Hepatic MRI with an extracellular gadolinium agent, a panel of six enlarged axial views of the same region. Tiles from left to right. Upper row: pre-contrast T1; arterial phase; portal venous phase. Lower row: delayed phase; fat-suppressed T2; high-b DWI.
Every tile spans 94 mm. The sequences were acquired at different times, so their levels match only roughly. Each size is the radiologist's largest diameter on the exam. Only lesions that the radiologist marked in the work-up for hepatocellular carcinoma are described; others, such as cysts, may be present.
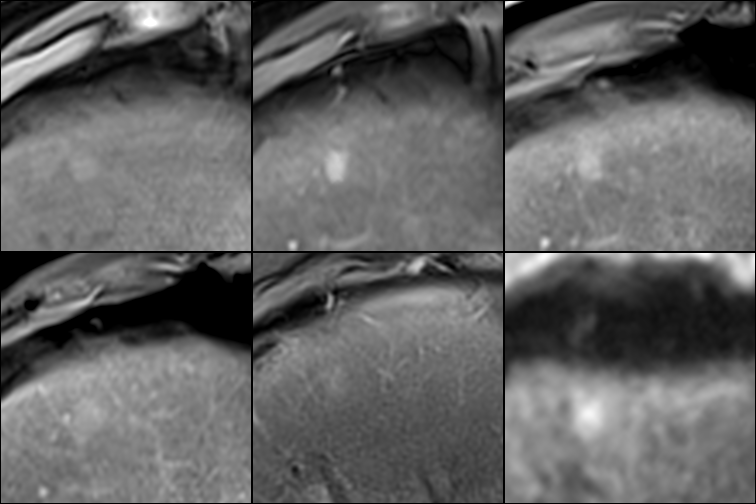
Description: There is a lesion in segment 2. It can be seen on pre-contrast T1. It enhances more than the liver in the arterial phase. It stays brighter than the liver in the portal venous phase (no washout) and shows no capsule. It remains hyperintense to the liver in the delayed phase without washout. It has high signal on high b-value diffusion. It is not visible on T2. These views pass off its widest part.
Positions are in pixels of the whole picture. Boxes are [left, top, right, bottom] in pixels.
On the pre-contrast T1 tile, the lesion lies within [69, 153, 99, 179]. On the high-b DWI tile, the lesion lies within [575, 403, 598, 436].
Conclusion: Lesion in segment 2. LI-RADS LR-4. The major features alone give LR-3; ancillary features allow a step up to LR-4. The radiologist's working diagnosis was a dysplastic nodule.